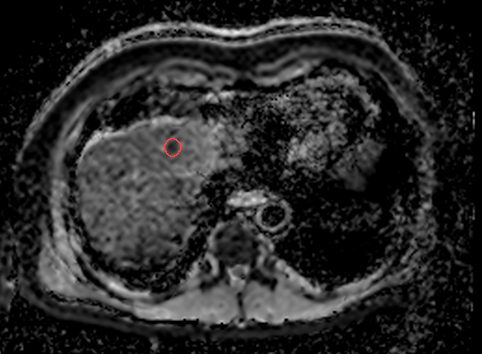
MRI of the liver, axial image.
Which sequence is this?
Apparent diffusion coefficient map.
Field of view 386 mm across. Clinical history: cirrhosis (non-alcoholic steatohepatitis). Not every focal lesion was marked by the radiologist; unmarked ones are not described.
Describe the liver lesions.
This image shows a 12 mm observation in segment 4. It is dark on the ADC map.
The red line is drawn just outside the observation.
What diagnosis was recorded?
On the whole exam it was read as LI-RADS category LR-5 (definitely HCC). HCC by imaging criteria.